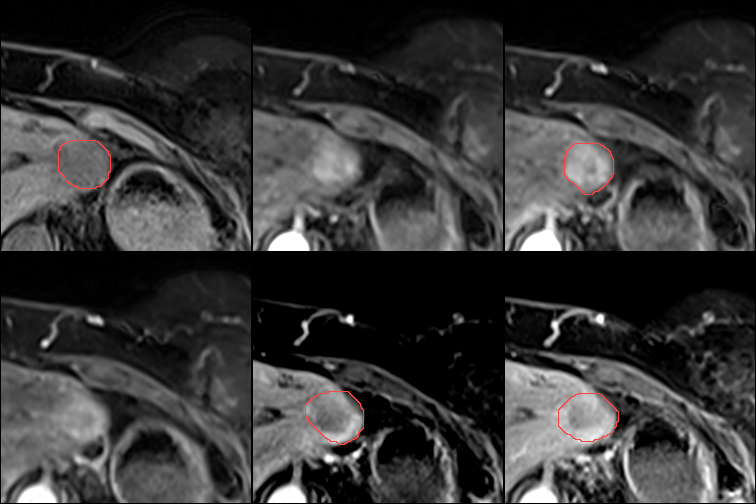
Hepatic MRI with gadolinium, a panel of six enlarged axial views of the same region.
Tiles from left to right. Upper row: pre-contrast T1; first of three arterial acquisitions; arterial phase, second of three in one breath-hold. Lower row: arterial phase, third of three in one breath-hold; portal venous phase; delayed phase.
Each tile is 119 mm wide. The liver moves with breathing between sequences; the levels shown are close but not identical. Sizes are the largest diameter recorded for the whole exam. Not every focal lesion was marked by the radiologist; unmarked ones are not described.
Findings: A 32 mm mass in the liver is seen. It is darker than the liver on pre-contrast T1. It shows arterial phase hyperenhancement. It washes out in the portal venous phase and is bordered by an enhancing capsule. It shows subtle washout in the delayed phase.
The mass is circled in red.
Conclusion: Mass of 32 mm in the liver. Major features: arterial phase hyperenhancement, washout and an enhancing capsule. Also recorded: fat in the lesion and necrosis. LI-RADS LR-5. Tissue diagnosis: moderately differentiated HCC.